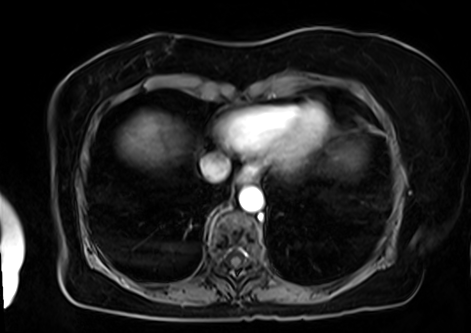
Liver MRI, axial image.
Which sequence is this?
Arterial phase T1 with fat suppression.
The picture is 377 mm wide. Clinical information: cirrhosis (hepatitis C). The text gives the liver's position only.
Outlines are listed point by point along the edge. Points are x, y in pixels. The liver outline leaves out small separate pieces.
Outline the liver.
Liver outline: (144, 112) (164, 115) (172, 119) (184, 135) (185, 150) (183, 158) (178, 165) (158, 166) (140, 161) (130, 154) (123, 146) (124, 129) (134, 117). Another part of it: (353, 139) (362, 140) (367, 149) (364, 162) (357, 173) (351, 175) (337, 175) (320, 169) (326, 155) (332, 149).